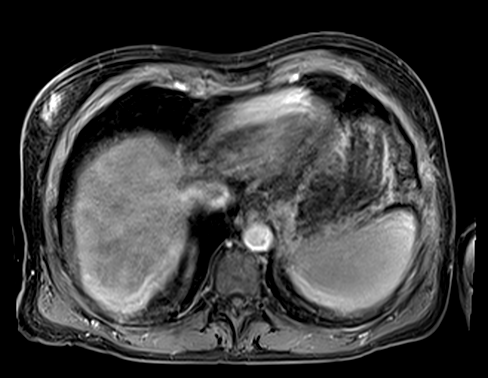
Hepatic MRI, transverse image.
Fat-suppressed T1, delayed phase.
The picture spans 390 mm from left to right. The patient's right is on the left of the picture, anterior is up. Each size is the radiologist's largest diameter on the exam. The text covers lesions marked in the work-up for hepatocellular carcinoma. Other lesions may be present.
{"impression": "No hepatocellular carcinoma was diagnosed in this patient. The liver is cirrhotic."}